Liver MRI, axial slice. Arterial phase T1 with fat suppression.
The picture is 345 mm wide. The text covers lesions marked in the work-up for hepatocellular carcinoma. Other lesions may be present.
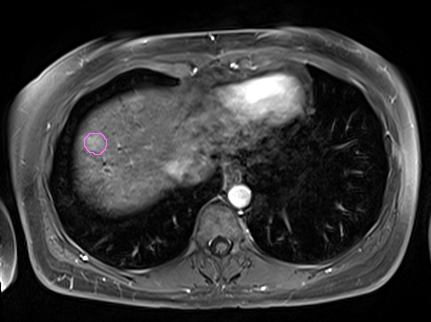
Reading: A 16 mm segment 8 observation is seen. It is brighter than the liver in the arterial phase.
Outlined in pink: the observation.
Conclusion: Reading of the full exam: LR-5, definitely HCC. Diagnosed as hepatocellular carcinoma on imaging.